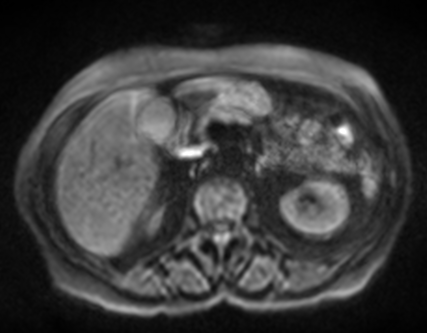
Liver MRI, axial image.
Diffusion-weighted, high b-value (b = 800).
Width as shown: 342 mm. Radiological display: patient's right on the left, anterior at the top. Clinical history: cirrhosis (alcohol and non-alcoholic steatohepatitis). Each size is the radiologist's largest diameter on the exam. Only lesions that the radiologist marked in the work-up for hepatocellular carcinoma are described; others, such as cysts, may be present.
- Impression: No hepatocellular carcinoma was diagnosed in this patient.